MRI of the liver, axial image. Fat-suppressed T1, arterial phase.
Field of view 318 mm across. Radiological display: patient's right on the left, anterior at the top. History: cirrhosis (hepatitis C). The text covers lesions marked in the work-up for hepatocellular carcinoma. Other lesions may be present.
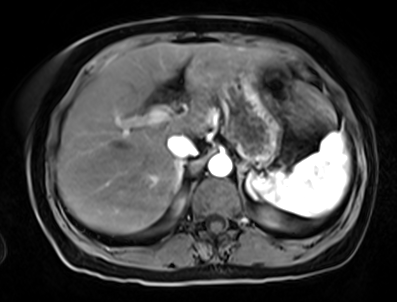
{"findings": "Lesion in segment 6. It has nearly the same signal as the liver in the arterial phase.",
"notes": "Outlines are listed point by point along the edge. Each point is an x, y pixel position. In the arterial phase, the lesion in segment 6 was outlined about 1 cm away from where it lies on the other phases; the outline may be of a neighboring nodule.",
"position": "The outline of the lesion runs through (119, 190) (128, 190) (129, 194) (127, 196) (122, 196) (119, 193)."}